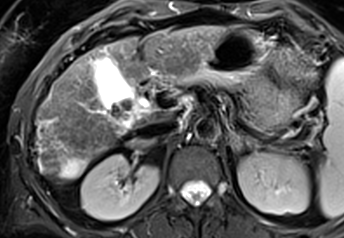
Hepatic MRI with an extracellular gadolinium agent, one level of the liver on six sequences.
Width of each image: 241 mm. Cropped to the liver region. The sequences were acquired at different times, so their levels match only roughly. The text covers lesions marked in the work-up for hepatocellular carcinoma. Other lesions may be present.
Image 1: T2 fat-sat. A 1.3 cm segment V lesion is slightly brighter than the liver on T2.
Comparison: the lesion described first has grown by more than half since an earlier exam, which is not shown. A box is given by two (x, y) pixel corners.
Bounding box of the lesion: (71, 66)-(86, 73).
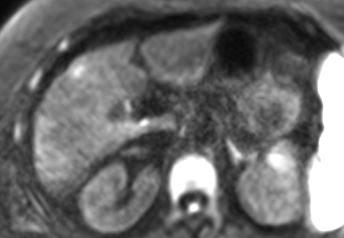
Image 2: DWI at high b-value (b = 800). The lesion has high signal on high b-value diffusion. Position of the lesion: (71, 65)-(84, 76).
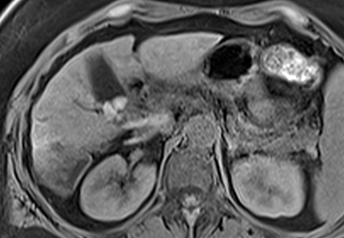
Image 3: Pre-contrast T1 with fat suppression. The lesion cannot be told from the liver on pre-contrast T1.
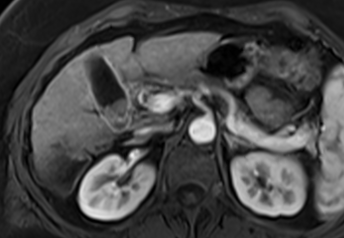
Image 4: Arterial phase T1 with fat suppression. The lesion is hyperenhancing in the arterial phase. The lesion lies within (69, 66)-(84, 75).
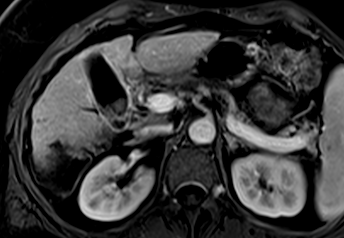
Image 5: T1 fat-sat after contrast, portal venous phase. The lesion has no correlate in the portal venous phase.
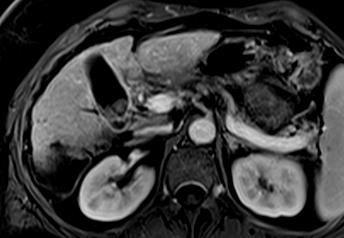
Image 6: Delayed phase T1 with fat suppression. The lesion is not visible in the delayed phase.
LR-4, probably HCC. The major features alone would give LR-5; the radiologist chose one step lower. Biopsy: well differentiated hepatocellular carcinoma.